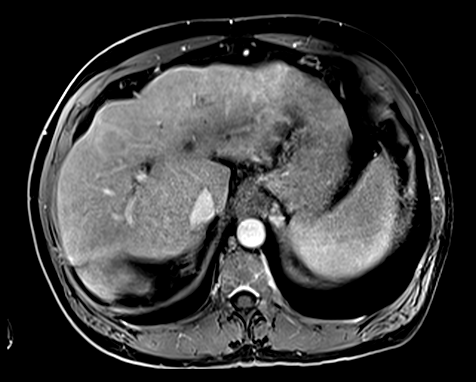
MRI of the liver, axial slice.
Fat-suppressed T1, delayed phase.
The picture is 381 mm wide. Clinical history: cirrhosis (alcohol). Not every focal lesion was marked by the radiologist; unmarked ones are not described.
This image shows an observation of 28 mm in segment VIII. It does not wash out in the delayed phase and has an enhancing capsule.
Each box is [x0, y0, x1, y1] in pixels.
Position of the observation: [98, 129, 128, 154]. On the whole exam it was read as LR-5 (definitely HCC). Diagnosed as hepatocellular carcinoma on imaging.